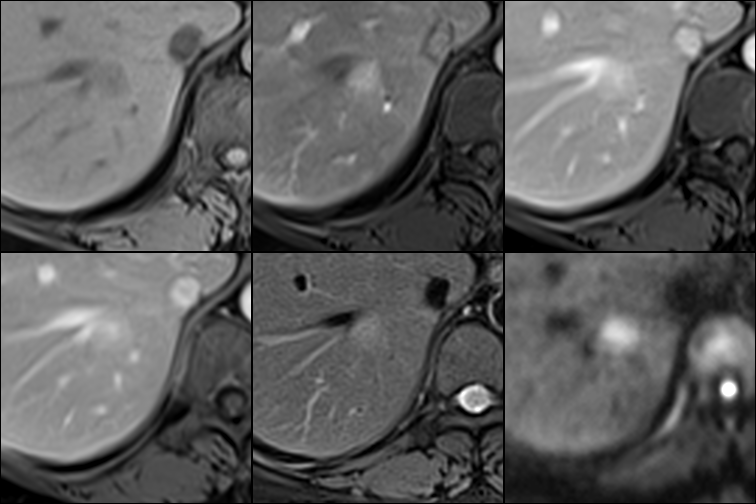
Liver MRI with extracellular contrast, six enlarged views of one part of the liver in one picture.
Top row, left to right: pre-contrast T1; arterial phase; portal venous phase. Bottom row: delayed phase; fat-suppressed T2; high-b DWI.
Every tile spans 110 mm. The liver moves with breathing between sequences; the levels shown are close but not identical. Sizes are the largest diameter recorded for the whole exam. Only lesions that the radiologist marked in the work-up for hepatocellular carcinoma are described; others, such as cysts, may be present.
There is a 21 mm segment 7 lesion. It is darker than the liver on pre-contrast T1. It shows arterial phase hyperenhancement. It is brighter than the liver in the portal venous phase and shows no capsule. It is brighter than the liver in the delayed phase. It is slightly brighter than the liver on T2. It has high signal on high b-value diffusion. The radiologist also recorded washout, which is hard to see on these views. LI-RADS category LR-5 (definitely HCC). Biopsy showed well differentiated hepatocellular carcinoma.